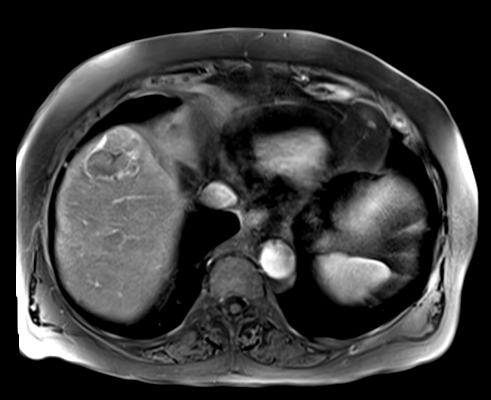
MRI abdomen, liver protocol, axial image.
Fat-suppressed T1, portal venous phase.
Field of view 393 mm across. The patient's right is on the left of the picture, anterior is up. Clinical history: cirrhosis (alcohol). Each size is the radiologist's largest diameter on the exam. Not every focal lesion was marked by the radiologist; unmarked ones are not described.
Description: There is a lesion of 57 mm in segment VIII. It shows subtle washout in the portal venous phase and has an enhancing capsule.
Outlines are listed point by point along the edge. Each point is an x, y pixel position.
Outline of the lesion: 118,127 126,127 138,135 141,144 138,156 140,163 137,172 133,177 123,180 89,177 84,169 87,156 109,130.
IMPRESSION: Reading of the full exam: LI-RADS LR-5. HCC by imaging criteria.